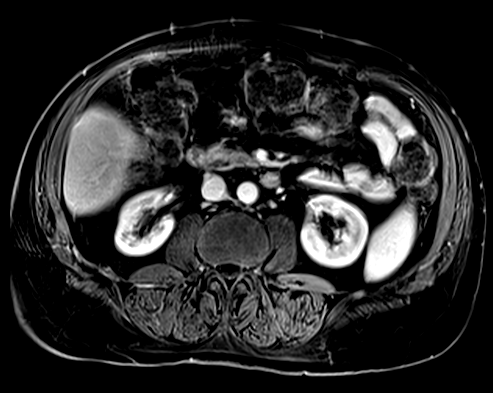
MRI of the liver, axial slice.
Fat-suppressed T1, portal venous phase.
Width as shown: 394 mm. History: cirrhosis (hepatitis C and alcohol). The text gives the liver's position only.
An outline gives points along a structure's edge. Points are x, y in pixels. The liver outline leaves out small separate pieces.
The liver's border passes through (90, 113) (106, 113) (111, 115) (137, 135) (142, 148) (138, 156) (131, 157) (126, 163) (121, 176) (120, 189) (115, 198) (95, 210) (82, 212) (74, 209) (69, 204) (66, 194) (66, 177) (68, 175) (69, 152) (71, 150) (71, 143) (75, 129) (83, 118).